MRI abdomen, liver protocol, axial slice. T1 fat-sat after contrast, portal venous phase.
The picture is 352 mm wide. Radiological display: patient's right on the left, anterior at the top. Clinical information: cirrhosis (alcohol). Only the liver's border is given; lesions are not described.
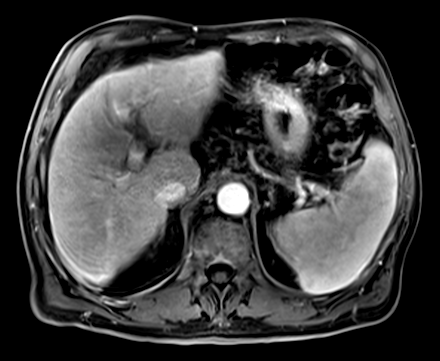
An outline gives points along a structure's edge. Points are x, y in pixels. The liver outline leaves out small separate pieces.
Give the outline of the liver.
The outline of the liver runs through (205, 51) (215, 51) (217, 53) (228, 51) (230, 53) (232, 64) (220, 84) (200, 131) (191, 135) (184, 135) (168, 129) (151, 129) (148, 134) (148, 142) (151, 146) (175, 146) (177, 148) (188, 149) (193, 152) (197, 160) (194, 177) (188, 182) (188, 176) (184, 172) (179, 169) (166, 168) (150, 181) (151, 196) (154, 198) (154, 201) (156, 203) (168, 203) (168, 209) (143, 241) (138, 252) (130, 260) (123, 263) (112, 263) (110, 261) (97, 260) (75, 249) (65, 237) (54, 210) (53, 169) (59, 142) (78, 99) (90, 86) (108, 72) (117, 71) (123, 68) (143, 68) (148, 65) (155, 65) (160, 62) (166, 62) (168, 60) (188, 56) (190, 54) (203, 53).